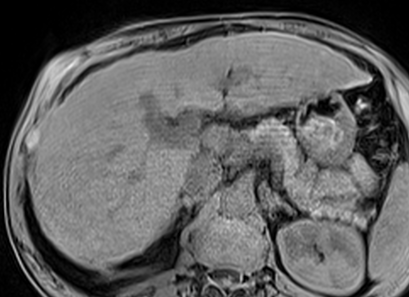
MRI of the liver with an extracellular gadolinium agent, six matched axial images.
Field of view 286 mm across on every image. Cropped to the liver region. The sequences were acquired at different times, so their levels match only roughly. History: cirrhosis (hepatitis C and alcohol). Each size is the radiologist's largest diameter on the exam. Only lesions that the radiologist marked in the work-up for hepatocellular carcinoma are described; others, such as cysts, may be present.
Image 1 of 6: Pre-contrast T1 with fat suppression. The 11 mm observation in segment 5 is not visible on pre-contrast T1.
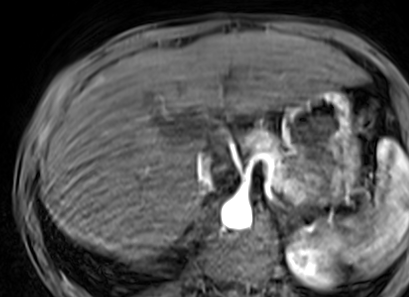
Image 2 of 6: Arterial phase, first of three in one breath-hold. The observation is hyperenhancing in the arterial phase.
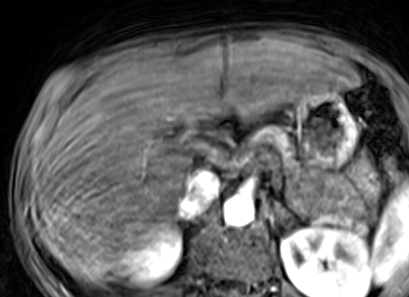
Image 3 of 6: Arterial phase, second of three in one breath-hold.
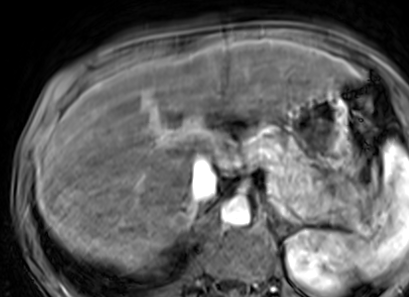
Image 4 of 6: Arterial phase, third of three in one breath-hold.
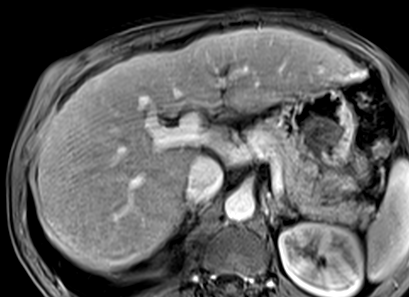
Image 5 of 6: Portal venous phase T1 with fat suppression. The observation is not visible in the portal venous phase.
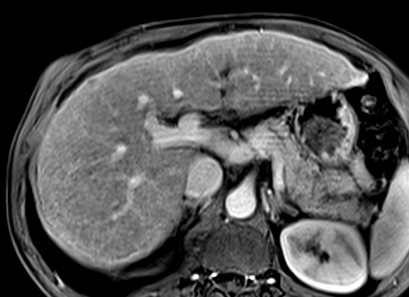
Image 6 of 6: Delayed phase T1 with fat suppression. The observation is about isointense to the liver in the delayed phase and is bordered by an enhancing capsule.
Washout in the delayed phase was recorded for this lesion and is subtle at most on these images. LI-RADS category LR-5 (definitely HCC). HCC by imaging criteria.